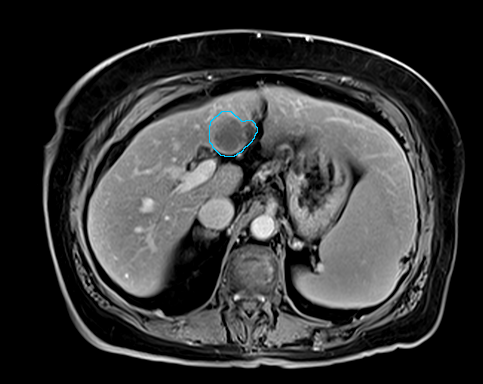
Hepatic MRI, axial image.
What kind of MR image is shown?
T1 fat-sat after contrast, delayed phase.
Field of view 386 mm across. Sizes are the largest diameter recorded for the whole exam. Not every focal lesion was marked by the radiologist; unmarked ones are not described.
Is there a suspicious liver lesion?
This image shows a 4.4 cm lesion in segment 4. It washes out in the delayed phase. An enhancing capsule in the delayed phase was recorded for this lesion.
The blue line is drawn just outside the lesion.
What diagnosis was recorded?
On the whole exam it was read as LI-RADS category LR-5 (definitely HCC). HCC by imaging criteria.